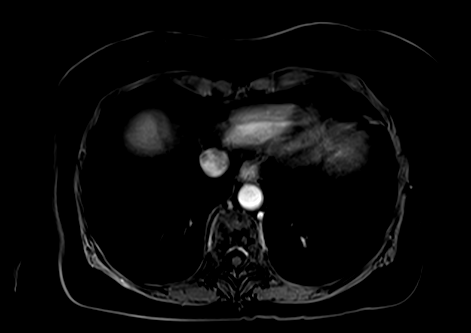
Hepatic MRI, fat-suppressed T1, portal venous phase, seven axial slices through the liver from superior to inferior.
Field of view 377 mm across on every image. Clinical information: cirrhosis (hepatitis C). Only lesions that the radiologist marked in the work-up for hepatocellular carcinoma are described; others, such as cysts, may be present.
1.
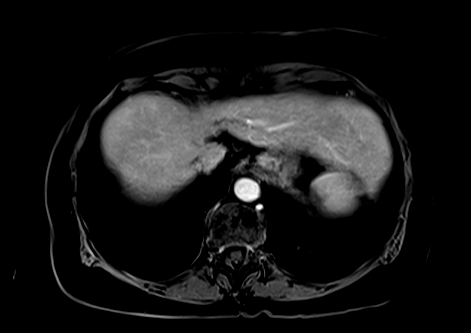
2.
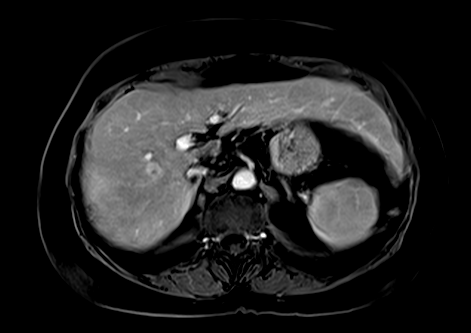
3. A 16 mm segment 8 observation stays brighter than the liver in the portal venous phase (no washout) and is bordered by an enhancing capsule.
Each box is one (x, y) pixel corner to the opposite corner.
Bounding box of the observation: (148, 161) to (162, 180).
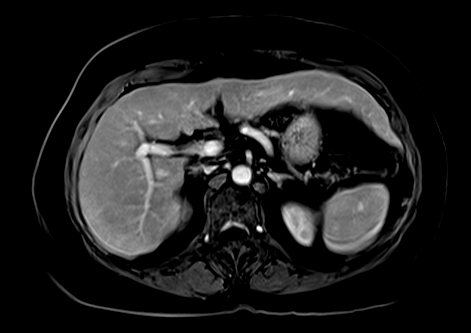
4.
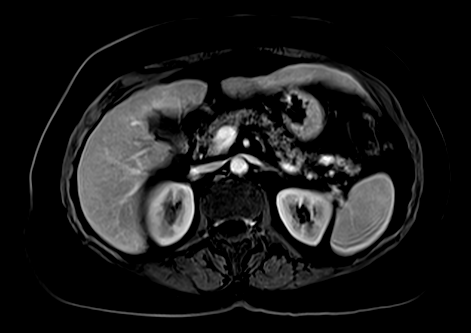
5.
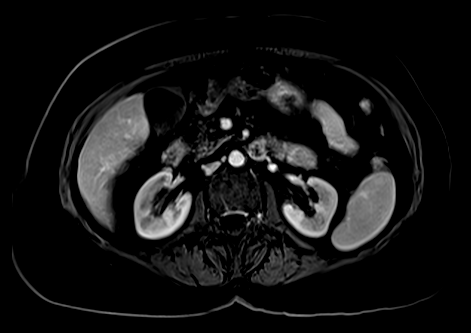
6.
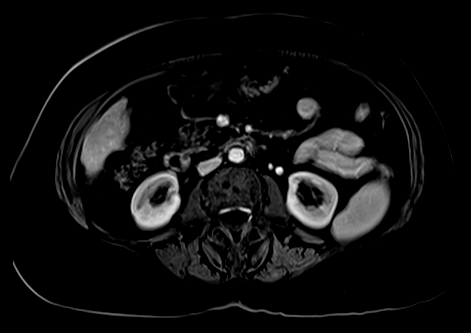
7.
One lesion marked on this exam: 16 mm segment 8 observation, recorded as HCC. Single tumor, very early stage by the Barcelona criteria. The radiologist recorded mild cirrhotic distortion.